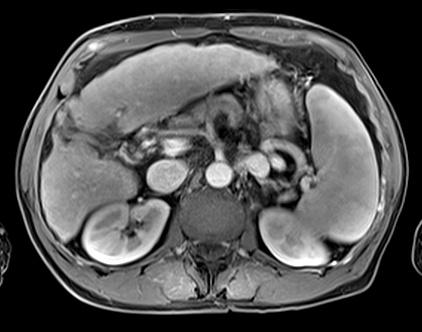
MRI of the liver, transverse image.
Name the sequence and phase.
Portal venous phase T1 with fat suppression.
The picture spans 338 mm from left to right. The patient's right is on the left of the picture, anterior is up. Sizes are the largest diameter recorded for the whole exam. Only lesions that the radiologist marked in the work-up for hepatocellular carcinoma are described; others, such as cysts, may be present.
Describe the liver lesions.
A 2.9 cm segment 5 nodule is seen. It is about isointense to the liver in the portal venous phase. The radiologist also recorded an enhancing capsule in the portal venous phase. Washout in the portal venous phase was recorded for this lesion and is subtle at most on this image.
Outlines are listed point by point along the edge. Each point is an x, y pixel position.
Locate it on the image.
Outline of the nodule: (77, 142) (92, 148) (95, 154) (95, 162) (91, 166) (77, 166) (71, 161) (68, 155) (68, 151).
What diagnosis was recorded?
With all sequences, the radiologist's category is LI-RADS category LR-5 (definitely HCC). Biopsy: well differentiated hepatocellular carcinoma.